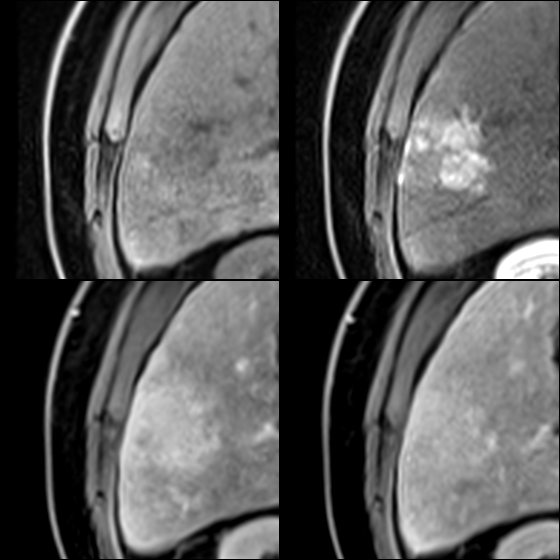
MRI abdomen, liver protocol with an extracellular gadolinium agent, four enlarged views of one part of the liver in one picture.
Top row, left to right: pre-contrast T1; arterial phase. Bottom row: portal venous phase; delayed phase.
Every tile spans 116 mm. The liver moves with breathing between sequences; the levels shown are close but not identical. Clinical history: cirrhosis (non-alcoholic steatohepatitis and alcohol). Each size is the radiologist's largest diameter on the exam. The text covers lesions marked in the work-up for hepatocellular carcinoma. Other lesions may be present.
- Findings: There is a 6.3 cm lesion in segments 5, 6, 7 and 8. It shows arterial phase hyperenhancement. It remains hyperintense to the liver in the portal venous phase without washout and shows no capsule. It remains hyperintense to the liver in the delayed phase without washout. It has no correlate on pre-contrast T1.
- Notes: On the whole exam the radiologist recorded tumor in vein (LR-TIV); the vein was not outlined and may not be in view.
- Impression: Lesion of 6.3 cm in segments 5, 6, 7 and 8. Further features on the exam: mosaic architecture. Biopsy showed hepatocellular carcinoma.